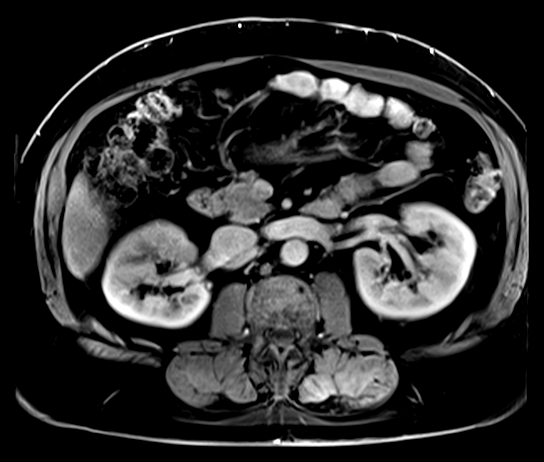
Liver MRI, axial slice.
Fat-suppressed T1, portal venous phase.
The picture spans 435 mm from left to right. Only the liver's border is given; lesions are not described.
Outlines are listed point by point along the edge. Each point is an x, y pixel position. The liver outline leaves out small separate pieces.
Liver outline: (79, 182) (81, 182) (90, 191) (96, 202) (106, 212) (110, 219) (108, 229) (106, 231) (105, 245) (83, 276) (77, 276) (72, 269) (67, 256) (67, 247) (65, 245) (67, 212) (74, 193) (74, 188).